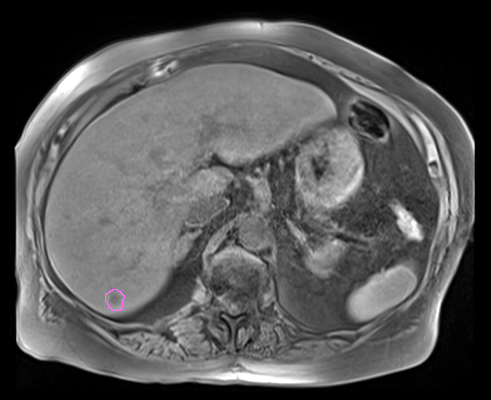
Hepatic MRI, axial image.
Unenhanced T1 fat-sat.
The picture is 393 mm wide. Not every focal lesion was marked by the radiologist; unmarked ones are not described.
{"findings": "16 mm nodule in segment VII. It is visible on pre-contrast T1.",
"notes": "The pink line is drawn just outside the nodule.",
"impression": "With all sequences, the radiologist's category is LI-RADS category LR-5 (definitely HCC). Diagnosed as hepatocellular carcinoma on imaging."}